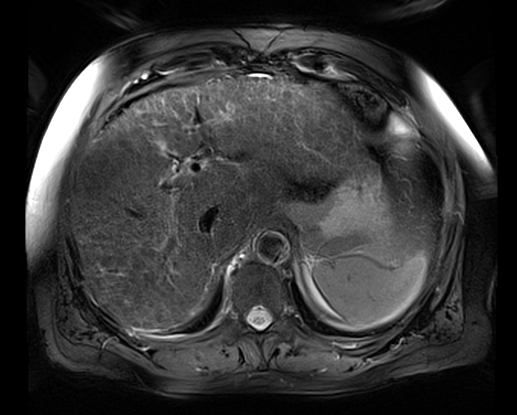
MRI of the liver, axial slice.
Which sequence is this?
T2 with fat suppression.
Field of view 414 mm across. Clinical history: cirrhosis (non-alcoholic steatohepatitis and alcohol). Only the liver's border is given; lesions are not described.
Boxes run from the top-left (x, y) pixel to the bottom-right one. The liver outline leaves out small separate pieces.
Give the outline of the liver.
Bounding box of the liver: (79, 79) to (348, 325).